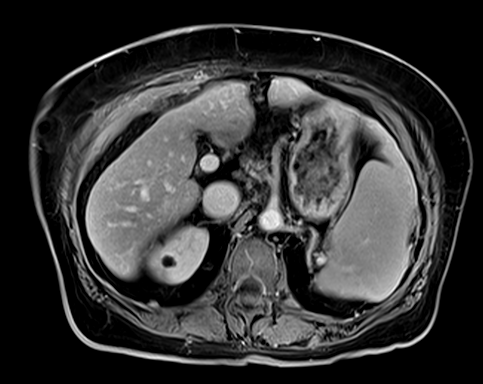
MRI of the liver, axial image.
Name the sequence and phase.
Fat-suppressed T1, delayed phase.
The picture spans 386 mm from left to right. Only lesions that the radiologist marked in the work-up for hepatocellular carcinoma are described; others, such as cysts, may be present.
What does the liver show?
44 mm segment 4 lesion. It shows washout in the delayed phase. This slice passes off its center. The radiologist also recorded an enhancing capsule in the delayed phase.